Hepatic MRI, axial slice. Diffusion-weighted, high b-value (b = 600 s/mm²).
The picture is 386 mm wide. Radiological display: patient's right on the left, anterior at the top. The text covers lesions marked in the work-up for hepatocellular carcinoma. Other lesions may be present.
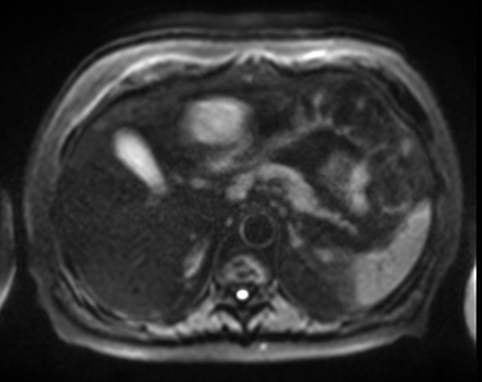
- Findings: This image shows a 6.2 cm mass in segments II and III. It is much brighter than the liver on high b-value diffusion.
- Impression: On the whole exam it was read as LI-RADS LR-5. Diagnosed as hepatocellular carcinoma on imaging.